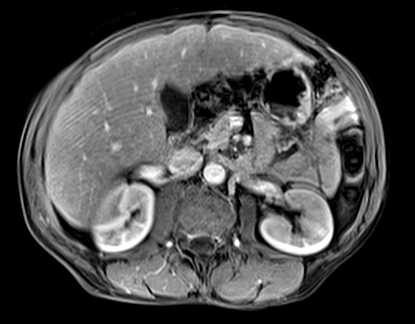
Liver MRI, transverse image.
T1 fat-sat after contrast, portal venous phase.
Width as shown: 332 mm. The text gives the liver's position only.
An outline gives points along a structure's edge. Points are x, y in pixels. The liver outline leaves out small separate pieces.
The liver's border passes through 200,26 202,26 205,34 209,34 218,26 227,26 240,29 248,34 264,35 283,41 305,57 313,60 313,62 310,65 301,61 297,64 283,64 279,67 267,67 264,64 259,64 234,73 221,68 208,77 184,83 177,80 165,80 156,93 156,102 165,135 162,153 156,160 135,163 117,171 91,209 88,221 85,224 82,223 62,208 47,182 50,130 59,108 91,69 104,60 110,59 121,49 139,41 171,35 182,28 198,28.